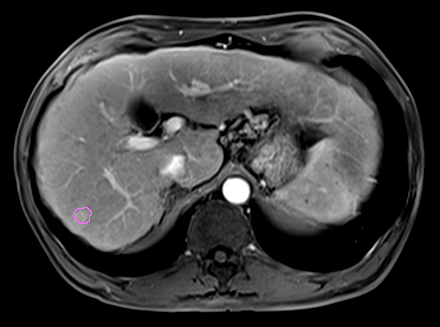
MRI abdomen, liver protocol, axial image.
T1 fat-sat after contrast, portal venous phase.
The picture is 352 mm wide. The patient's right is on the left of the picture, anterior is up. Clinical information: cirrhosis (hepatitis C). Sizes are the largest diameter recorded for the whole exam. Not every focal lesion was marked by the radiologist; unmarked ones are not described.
Reading: A 15 mm segment VII lesion is seen. It stays brighter than the liver in the portal venous phase (no washout). This slice passes off its center.
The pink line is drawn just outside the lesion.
IMPRESSION: With all sequences, the radiologist's category is LI-RADS LR-5. HCC by imaging criteria.